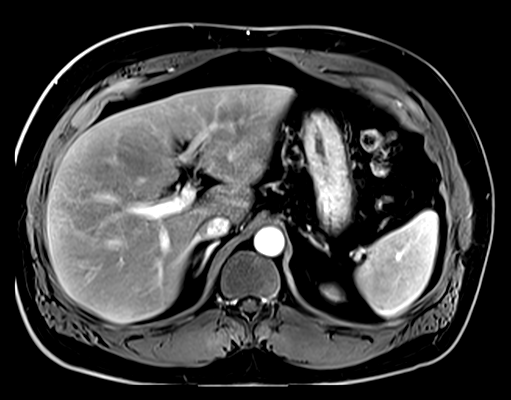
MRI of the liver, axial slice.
T1 fat-sat after contrast, portal venous phase.
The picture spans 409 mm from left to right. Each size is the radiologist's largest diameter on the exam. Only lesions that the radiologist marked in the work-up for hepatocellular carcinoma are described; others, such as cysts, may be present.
IMPRESSION: No HCC was found on this exam. Chronic liver disease without cirrhosis.
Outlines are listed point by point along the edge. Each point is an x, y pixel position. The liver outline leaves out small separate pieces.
The liver's border passes through 262,87 285,88 292,95 272,118 270,145 261,170 254,178 245,184 221,178 204,165 204,160 195,141 189,136 182,136 173,144 175,176 164,187 158,198 159,200 144,201 128,209 131,215 143,216 160,226 166,220 179,215 202,201 207,193 218,185 245,187 250,195 247,209 237,220 226,212 215,212 208,215 197,226 190,237 186,262 172,299 161,309 143,317 110,320 98,314 68,290 57,273 51,247 52,198 56,176 66,153 88,131 117,116 203,91 248,90.